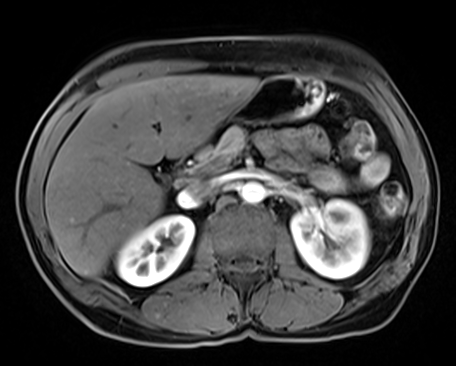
MRI of the liver, transverse image.
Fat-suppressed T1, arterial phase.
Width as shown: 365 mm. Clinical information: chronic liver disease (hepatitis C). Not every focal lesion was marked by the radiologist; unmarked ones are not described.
Summary: This patient had no HCC.
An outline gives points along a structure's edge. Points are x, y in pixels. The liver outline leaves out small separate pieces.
The liver's border passes through 186,76 258,80 235,110 218,122 215,129 185,157 183,153 170,157 167,154 167,149 163,152 161,158 155,163 145,163 125,155 122,157 122,160 126,163 142,168 149,175 160,193 160,209 147,224 112,253 109,261 101,270 89,273 76,269 58,245 55,235 51,229 47,213 47,192 49,182 60,151 78,129 83,119 107,95 133,87 139,83 155,79.